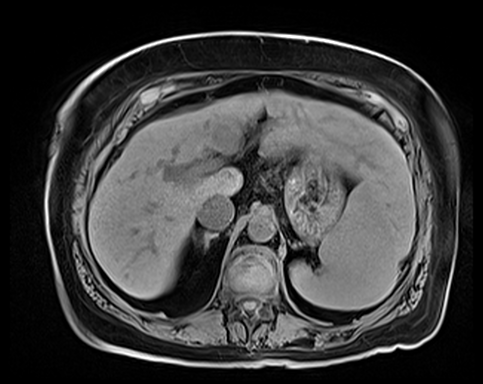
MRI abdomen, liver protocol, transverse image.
Pre-contrast T1 with fat suppression.
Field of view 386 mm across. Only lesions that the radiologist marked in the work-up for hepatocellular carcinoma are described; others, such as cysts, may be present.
- Findings: There is a 44 mm segment 4 lesion. It has low signal on pre-contrast T1. This slice passes off its center.
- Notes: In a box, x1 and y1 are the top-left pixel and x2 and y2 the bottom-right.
- Position: Position of the lesion: x1=210 y1=120 x2=239 y2=152.
- Impression: Reading of the full exam: LR-5 (definitely HCC). HCC by imaging criteria.